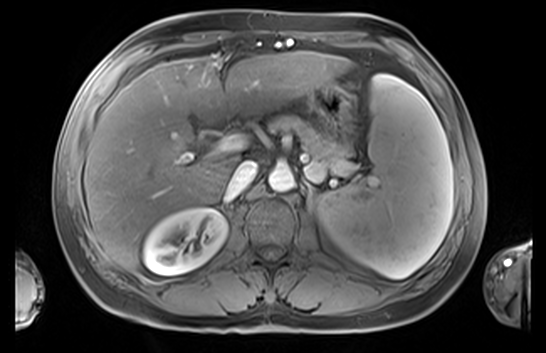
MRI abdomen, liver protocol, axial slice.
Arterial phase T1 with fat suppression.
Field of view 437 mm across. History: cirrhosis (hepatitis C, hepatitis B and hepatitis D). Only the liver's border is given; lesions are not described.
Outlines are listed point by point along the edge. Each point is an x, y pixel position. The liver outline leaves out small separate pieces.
The outline of the liver runs through (282, 56) (336, 57) (344, 62) (352, 64) (355, 67) (355, 70) (337, 86) (323, 93) (316, 93) (298, 100) (281, 110) (271, 113) (267, 117) (262, 117) (257, 120) (249, 130) (250, 140) (253, 144) (254, 153) (256, 155) (256, 170) (249, 181) (232, 196) (225, 199) (221, 204) (212, 209) (207, 209) (205, 211) (182, 212) (179, 214) (167, 214) (161, 218) (152, 227) (149, 236) (145, 241) (140, 266) (138, 268) (131, 266) (119, 256) (104, 239) (101, 238) (87, 212) (87, 152) (89, 150) (89, 133) (96, 121) (99, 111) (106, 105) (109, 98) (136, 74) (166, 61) (173, 61) (175, 59) (205, 59) (207, 57).